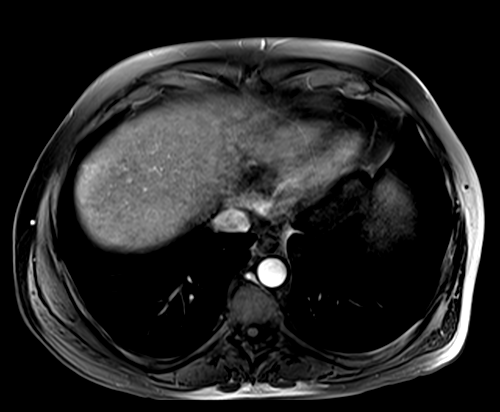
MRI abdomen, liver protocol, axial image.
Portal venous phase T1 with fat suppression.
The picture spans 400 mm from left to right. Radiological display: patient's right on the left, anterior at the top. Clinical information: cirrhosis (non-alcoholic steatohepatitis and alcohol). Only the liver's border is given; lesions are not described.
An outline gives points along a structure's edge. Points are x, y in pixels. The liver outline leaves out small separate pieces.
The outline of the liver runs through (202, 90) (247, 90) (253, 93) (263, 94) (274, 99) (329, 102) (331, 104) (349, 105) (355, 108) (367, 121) (365, 153) (335, 184) (324, 189) (318, 195) (314, 196) (301, 206) (293, 209) (288, 209) (282, 212) (259, 212) (247, 209) (226, 210) (221, 212) (212, 220) (206, 221) (190, 231) (184, 232) (170, 242) (162, 243) (159, 246) (149, 246) (130, 253) (111, 253) (108, 250) (99, 248) (87, 237) (82, 229) (76, 210) (73, 206) (71, 168) (77, 154) (84, 146) (87, 146) (97, 140) (105, 129) (107, 129) (123, 113) (132, 107) (143, 102) (167, 99) (169, 97) (178, 97) (181, 94).